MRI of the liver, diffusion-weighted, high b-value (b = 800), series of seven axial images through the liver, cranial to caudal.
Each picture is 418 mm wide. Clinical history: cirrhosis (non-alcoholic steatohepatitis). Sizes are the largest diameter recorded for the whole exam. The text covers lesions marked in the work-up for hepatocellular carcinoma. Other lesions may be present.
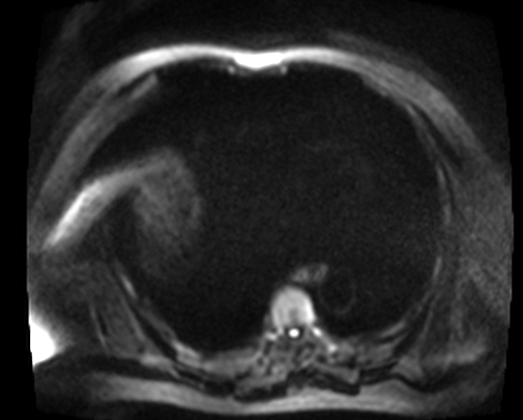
(1/7)
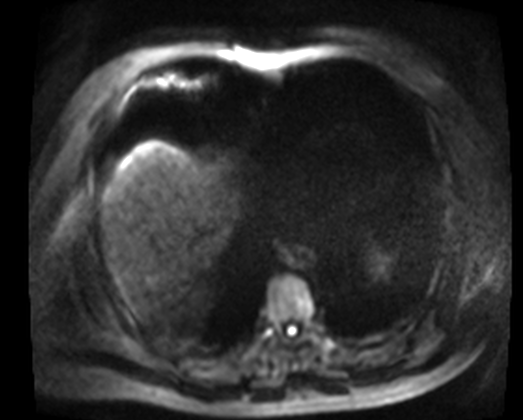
(2/7)
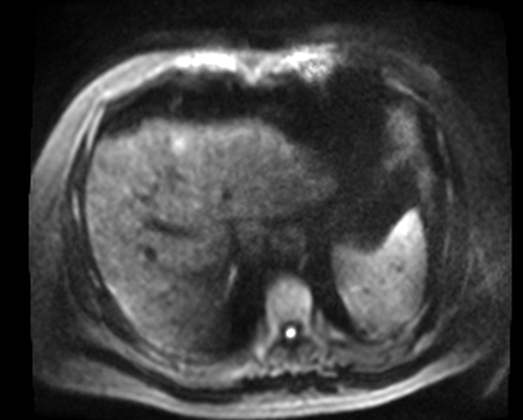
(3/7) A lesion in segment 2 has high signal on high b-value diffusion.
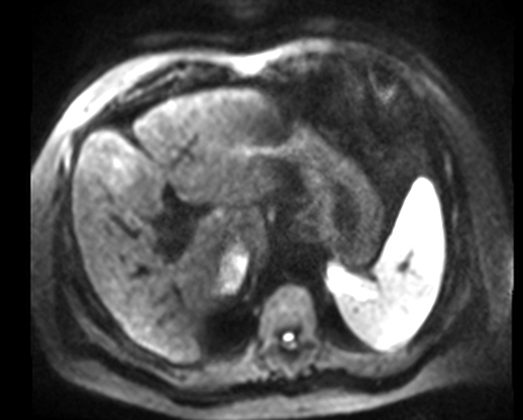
(4/7) A 32 mm segment 4 lesion is mildly hyperintense on high b-value diffusion.
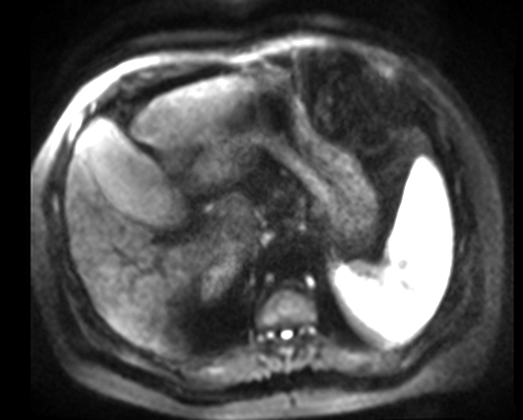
(5/7)
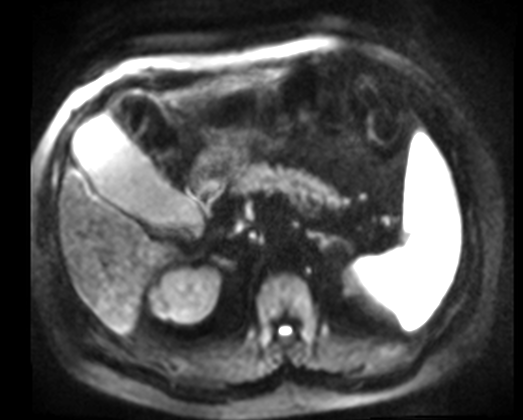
(6/7)
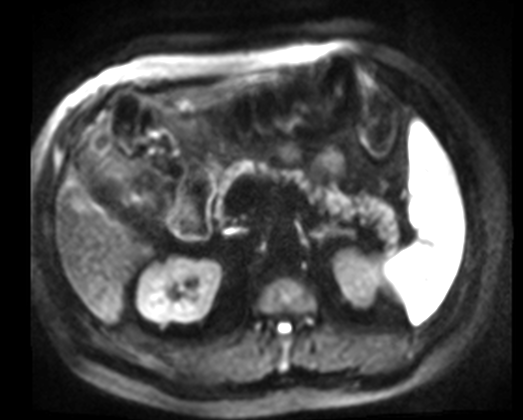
(7/7) An 18 mm segment 5 lesion is hyperintense on high b-value diffusion.
Description: The lesion of 26 mm in segment 8 has no correlate on high b-value diffusion. The 21 mm segment 6 lesion has no correlate on high b-value diffusion.
IMPRESSION: Five lesions marked on this exam: 21 mm segment 6 lesion, LR-3, presumed dysplastic nodule; 26 mm lesion in segment 8, LR-3, presumed dysplastic nodule; 18 mm lesion in segment 5, LR-4, presumed dysplastic nodule; 32 mm lesion in segment 4, LR-5, HCC by imaging; lesion in segment 2, LR-4, presumed dysplastic nodule. Single tumor, early stage by the Barcelona criteria. Background liver as recorded for the exam: moderate cirrhotic distortion and varices as a sign of portal hypertension.